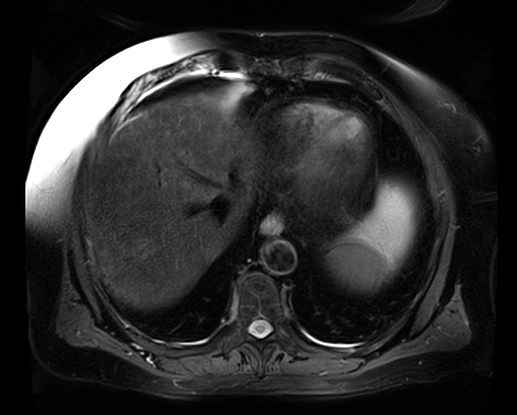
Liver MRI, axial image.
T2 fat-sat.
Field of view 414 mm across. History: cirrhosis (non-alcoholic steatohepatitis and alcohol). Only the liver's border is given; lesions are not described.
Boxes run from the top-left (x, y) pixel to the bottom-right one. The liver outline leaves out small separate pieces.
The liver lies within (95, 94) to (250, 302).